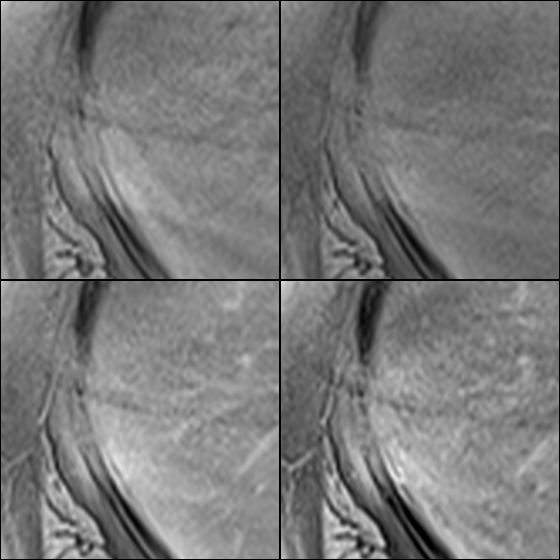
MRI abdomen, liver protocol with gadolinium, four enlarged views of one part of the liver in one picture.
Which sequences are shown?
Top row, left to right: pre-contrast T1; arterial phase. Bottom row: portal venous phase; delayed phase.
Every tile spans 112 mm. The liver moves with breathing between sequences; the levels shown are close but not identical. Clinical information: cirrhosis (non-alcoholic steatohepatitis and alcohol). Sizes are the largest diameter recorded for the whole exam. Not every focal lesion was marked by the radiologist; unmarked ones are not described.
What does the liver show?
No hepatocellular carcinoma was diagnosed in this patient.